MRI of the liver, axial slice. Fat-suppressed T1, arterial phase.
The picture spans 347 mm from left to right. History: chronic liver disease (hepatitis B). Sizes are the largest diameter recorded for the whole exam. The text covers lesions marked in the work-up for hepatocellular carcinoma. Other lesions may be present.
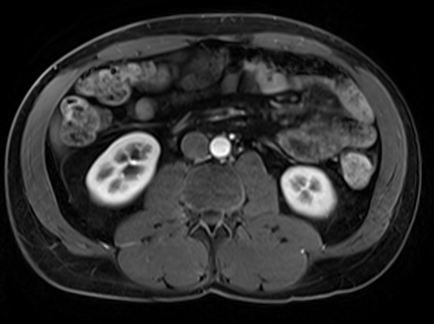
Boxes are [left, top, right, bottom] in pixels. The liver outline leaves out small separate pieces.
Bounding box of the liver: [50, 114, 62, 150].